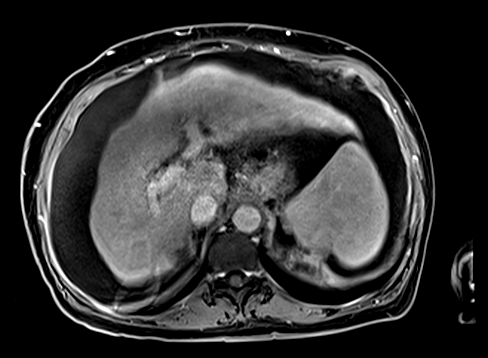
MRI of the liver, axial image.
Portal venous phase T1 with fat suppression.
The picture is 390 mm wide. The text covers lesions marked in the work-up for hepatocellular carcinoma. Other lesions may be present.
{"findings": "This image shows an 18 mm observation in segment III. It is about isointense to the liver in the portal venous phase and shows no capsule. This slice passes off its center. The radiologist also recorded washout in the portal venous phase, which is at most subtle on this image.",
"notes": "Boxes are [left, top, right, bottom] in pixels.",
"position": "Bounding box of the observation: [199, 77, 213, 87].", "impression": "Reading of the full exam: LR-5 (definitely HCC). HCC by imaging criteria."}